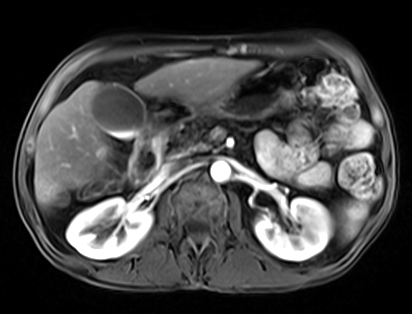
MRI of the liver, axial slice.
Fat-suppressed T1, arterial phase.
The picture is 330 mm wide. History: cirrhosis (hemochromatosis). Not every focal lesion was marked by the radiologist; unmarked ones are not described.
This image shows a 15 mm segment 5 lesion. It enhances more than the liver in the arterial phase.
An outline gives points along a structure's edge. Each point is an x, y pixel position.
The outline of the lesion runs through 102,147 107,148 106,158 104,160 98,158 97,156 98,150. On the whole exam it was read as LR-4 (probably HCC). Tissue diagnosis: moderately differentiated HCC.